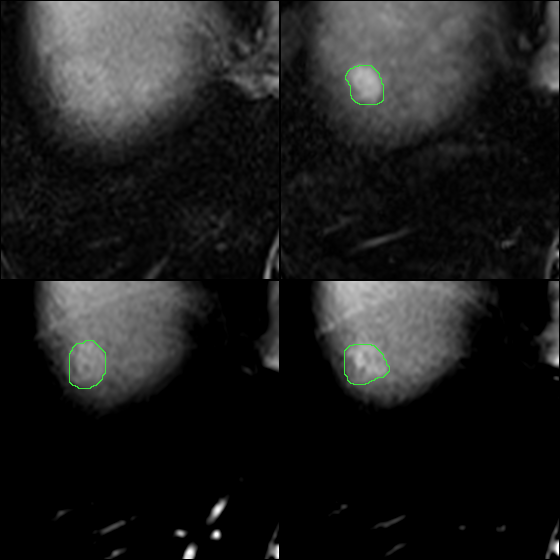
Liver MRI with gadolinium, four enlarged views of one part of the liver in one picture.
Tiles from left to right. Upper row: pre-contrast T1; arterial phase. Lower row: portal venous phase; delayed phase.
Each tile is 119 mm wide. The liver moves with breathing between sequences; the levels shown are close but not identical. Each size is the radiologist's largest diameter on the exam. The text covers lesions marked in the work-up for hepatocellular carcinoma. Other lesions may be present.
Reading: This image shows a lesion of 1.9 cm in segment 8. It enhances more than the liver in the arterial phase. It is brighter than the liver in the portal venous phase and has no enhancing capsule. It is brighter than the liver in the delayed phase. It has no correlate on pre-contrast T1. The radiologist also recorded washout, which is hard to see on these views.
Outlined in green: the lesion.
Impression: 1.9 cm lesion in segment 8. Major features: arterial phase hyperenhancement and washout. LI-RADS LR-4. The major features alone would give LR-5; the radiologist chose one step lower. Recorded as a presumed dysplastic nodule; not diagnosed as HCC.